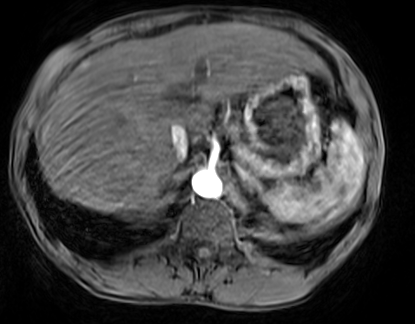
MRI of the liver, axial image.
Fat-suppressed T1, arterial phase.
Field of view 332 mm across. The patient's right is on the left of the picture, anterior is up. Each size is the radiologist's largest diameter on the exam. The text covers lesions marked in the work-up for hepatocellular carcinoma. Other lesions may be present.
- Findings: An 11 mm segment V nodule is seen. It shows arterial phase hyperenhancement. It is cut away from its widest part here.
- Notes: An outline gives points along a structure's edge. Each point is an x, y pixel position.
- Position: Outline of the nodule: (82, 62) (88, 62) (88, 65) (86, 67) (82, 67).
- Impression: Reading of the full exam: LR-5, definitely HCC. Diagnosed as hepatocellular carcinoma on imaging.